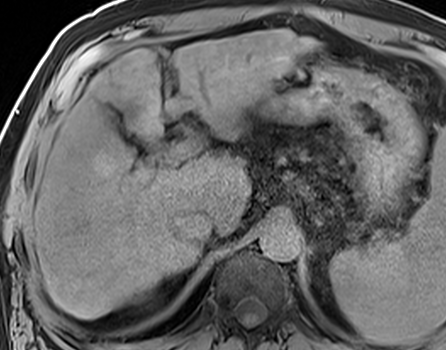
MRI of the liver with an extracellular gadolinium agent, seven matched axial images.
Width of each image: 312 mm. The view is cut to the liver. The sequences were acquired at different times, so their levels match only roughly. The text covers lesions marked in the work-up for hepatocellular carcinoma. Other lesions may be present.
Image 1: Unenhanced T1 fat-sat. An 18 mm segment 5 nodule is brighter than the liver on pre-contrast T1.
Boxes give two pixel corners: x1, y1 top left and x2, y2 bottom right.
Bounding box of the nodule: x1=92 y1=154 x2=115 y2=176.
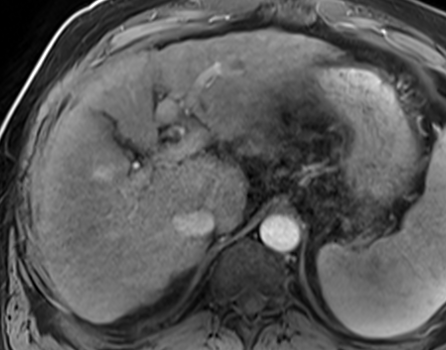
Image 2: T1 fat-sat after contrast, arterial phase. The nodule shows arterial phase hyperenhancement. Bounding box of the nodule: x1=95 y1=165 x2=113 y2=179.
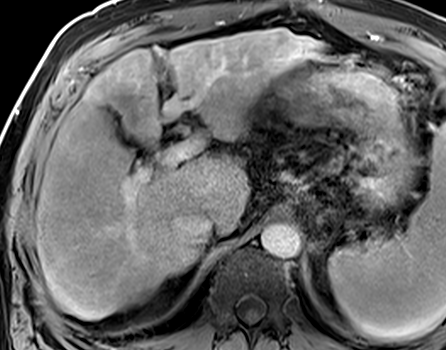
Image 3: Fat-suppressed T1, portal venous phase. The nodule is not visible in the portal venous phase.
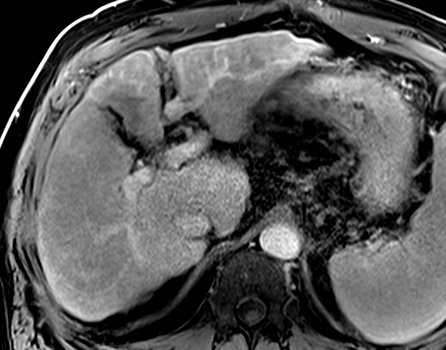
Image 4: Delayed phase T1 with fat suppression. The nodule has no correlate in the delayed phase.
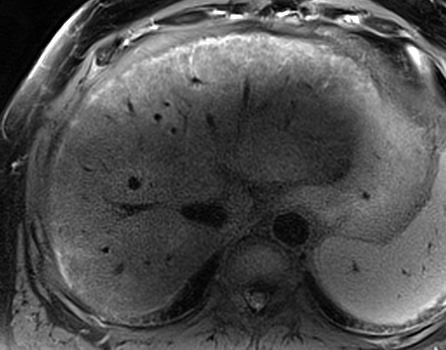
Image 5: T2 fat-sat. The nodule cannot be told from the liver on T2.
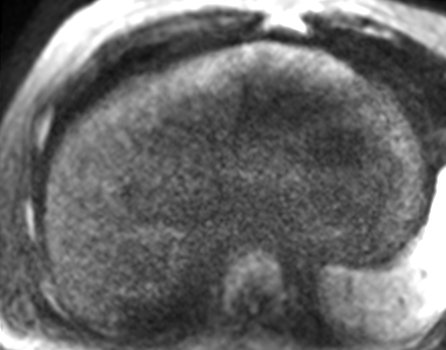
Image 6: Diffusion-weighted, high b-value (b = 800). The nodule cannot be told from the liver on high b-value diffusion.
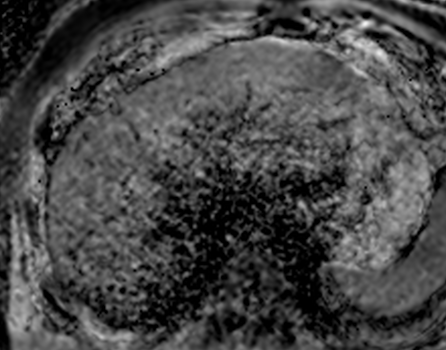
Image 7: Apparent diffusion coefficient map. The nodule has no correlate on the ADC map.
FINDINGS: No restricted diffusion is seen.
Conclusion: 18 mm nodule in segment 5. Major features: arterial phase hyperenhancement. LI-RADS category LR-3 (intermediate probability of malignancy). Biopsy showed well differentiated hepatocellular carcinoma.